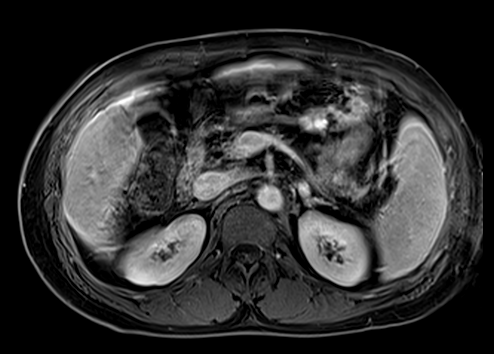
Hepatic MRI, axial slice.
Fat-suppressed T1, delayed phase.
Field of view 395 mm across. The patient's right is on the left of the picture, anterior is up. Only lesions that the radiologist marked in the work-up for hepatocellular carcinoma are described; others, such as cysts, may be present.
Findings: There is a lesion in segment 5. It is brighter than the liver in the delayed phase.
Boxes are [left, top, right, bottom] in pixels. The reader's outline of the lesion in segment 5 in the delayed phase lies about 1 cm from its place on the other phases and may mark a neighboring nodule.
The lesion lies within [108, 106, 116, 113].